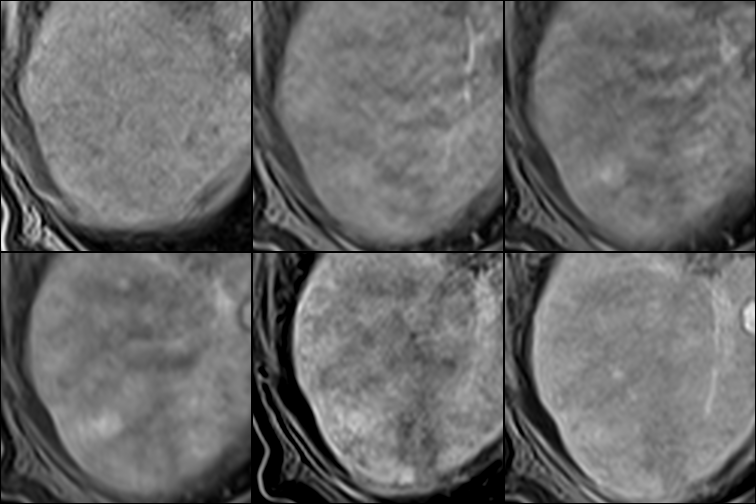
Hepatic MRI with an extracellular gadolinium agent, six enlarged views of one part of the liver in one picture.
Tiles from left to right. Upper row: pre-contrast T1; first of three arterial acquisitions; arterial phase, second of three in one breath-hold. Lower row: third of three arterial acquisitions; portal venous phase; delayed phase.
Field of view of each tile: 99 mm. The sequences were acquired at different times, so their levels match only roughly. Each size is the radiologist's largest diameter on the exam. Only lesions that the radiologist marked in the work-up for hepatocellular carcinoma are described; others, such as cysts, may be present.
This image shows a 13 mm lesion in segment 7. It shows arterial phase hyperenhancement. It stays brighter than the liver in the portal venous phase (no washout) and shows no capsule. It shows subtle washout in the delayed phase. It is not visible on pre-contrast T1. LR-5, definitely HCC. Tissue diagnosis: moderately differentiated HCC.